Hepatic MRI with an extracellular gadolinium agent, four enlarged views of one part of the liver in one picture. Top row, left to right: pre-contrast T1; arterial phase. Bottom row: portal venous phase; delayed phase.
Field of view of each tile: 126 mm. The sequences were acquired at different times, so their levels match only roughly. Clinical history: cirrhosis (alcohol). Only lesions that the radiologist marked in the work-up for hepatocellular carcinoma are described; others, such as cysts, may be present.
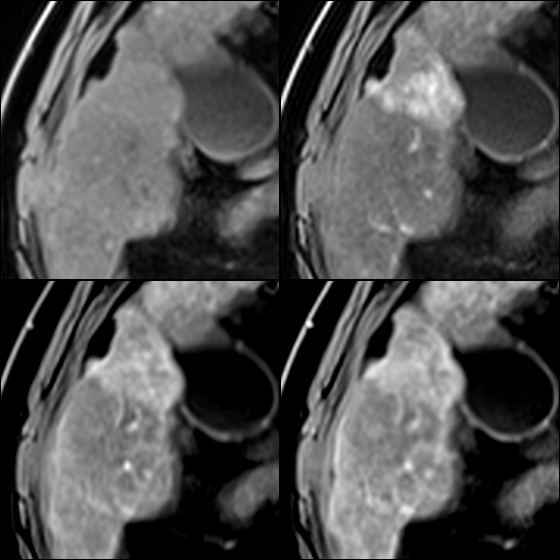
Findings: This image shows a 48 mm mass in segment 5. It enhances more than the liver in the arterial phase. It is brighter than the liver in the portal venous phase. It is brighter than the liver in the delayed phase. It cannot be told from the liver on pre-contrast T1. The radiologist also recorded an enhancing capsule. Washout was recorded for this lesion but is not obvious on these views.
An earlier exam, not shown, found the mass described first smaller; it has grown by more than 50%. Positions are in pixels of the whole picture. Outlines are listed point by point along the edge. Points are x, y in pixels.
On the portal venous phase tile, the outline of the mass runs through 151,335 168,348 181,376 181,392 167,409 152,409 130,393 102,384 88,370 92,360 120,363 146,350.
Conclusion: 48 mm mass in segment 5. Major LI-RADS features recorded: arterial phase hyperenhancement, washout, an enhancing capsule and threshold growth. LR-5, definitely HCC. Tissue diagnosis: well differentiated HCC.